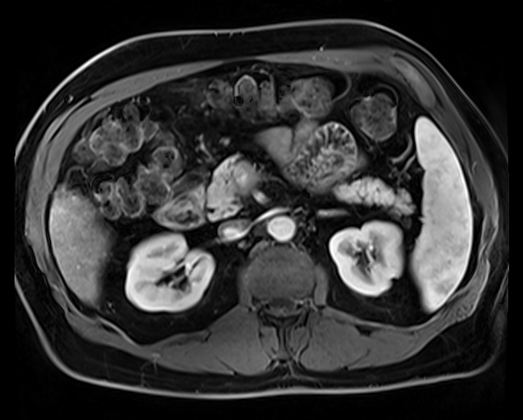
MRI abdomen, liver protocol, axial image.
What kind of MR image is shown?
Fat-suppressed T1, arterial phase.
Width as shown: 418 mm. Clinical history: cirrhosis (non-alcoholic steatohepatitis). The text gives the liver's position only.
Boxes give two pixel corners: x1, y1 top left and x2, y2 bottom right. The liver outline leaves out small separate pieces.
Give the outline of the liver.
The liver lies within x1=55 y1=202 x2=97 y2=297.